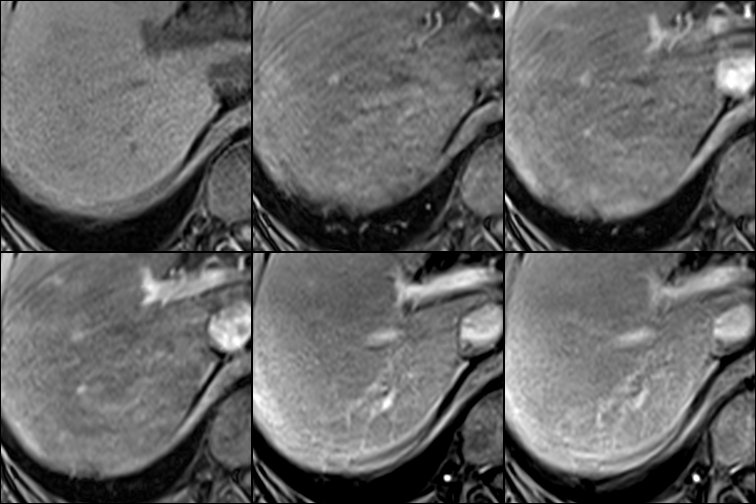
MRI of the liver with gadolinium, six enlarged views of one part of the liver in one picture.
Tiles from left to right. Upper row: pre-contrast T1; first of three arterial acquisitions; arterial phase, second of three in one breath-hold. Lower row: arterial phase, third of three in one breath-hold; portal venous phase; delayed phase.
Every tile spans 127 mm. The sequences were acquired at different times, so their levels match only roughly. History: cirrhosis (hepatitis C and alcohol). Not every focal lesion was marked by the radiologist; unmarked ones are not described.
Findings: This image shows a 9 mm segment 8 lesion. It enhances more than the liver in the arterial phase. It is about isointense to the liver in the portal venous phase and shows no capsule. It has no correlate on pre-contrast T1 or in the delayed phase. The radiologist also recorded washout in the portal venous phase, which is at most subtle on these views.
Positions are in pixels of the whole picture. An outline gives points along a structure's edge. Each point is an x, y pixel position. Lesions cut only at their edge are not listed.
Outline of the lesion on the portal venous phase tile: (331, 332) (336, 337) (334, 343) (328, 343) (328, 335). On the third arterial phase tile, the outline of the lesion runs through (73, 333) (84, 333) (84, 338) (79, 343) (72, 343).
IMPRESSION: Lesion of 9 mm in segment 8. Major features: arterial phase hyperenhancement and washout. LR-4 (probably HCC). The radiologist's working diagnosis was a dysplastic nodule.